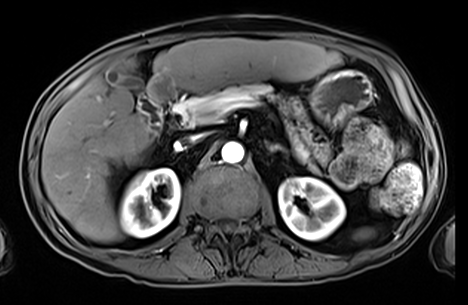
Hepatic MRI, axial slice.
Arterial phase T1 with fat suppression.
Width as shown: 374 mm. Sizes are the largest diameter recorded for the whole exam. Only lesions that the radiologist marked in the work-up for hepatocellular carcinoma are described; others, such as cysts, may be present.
FINDINGS: This image shows a 26 mm lesion in segment III. It enhances slightly more than the liver in the arterial phase.
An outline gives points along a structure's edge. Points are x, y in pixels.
The outline of the lesion runs through (157, 72) (167, 72) (177, 85) (178, 96) (174, 102) (169, 104) (157, 104) (145, 93) (145, 86) (148, 80).
Summary: Reading of the full exam: LR-5 (definitely HCC). Biopsy showed poorly differentiated hepatocellular carcinoma.